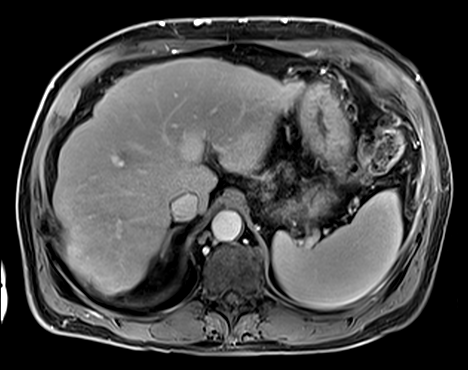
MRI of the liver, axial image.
Portal venous phase T1 with fat suppression.
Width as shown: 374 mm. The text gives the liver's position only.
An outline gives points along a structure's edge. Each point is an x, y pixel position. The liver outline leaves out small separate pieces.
The outline of the liver runs through (189, 60) (221, 62) (249, 72) (259, 78) (264, 78) (283, 88) (299, 83) (304, 83) (304, 88) (300, 97) (294, 102) (292, 111) (282, 110) (279, 112) (279, 116) (273, 124) (269, 148) (261, 156) (254, 169) (243, 172) (227, 169) (222, 163) (219, 148) (212, 141) (207, 140) (202, 145) (199, 162) (215, 178) (214, 185) (206, 193) (205, 212) (201, 214) (198, 212) (200, 197) (195, 192) (172, 196) (169, 200) (171, 220) (147, 258) (141, 273) (135, 280) (125, 286) (112, 291) (104, 291) (95, 286) (74, 266) (63, 241) (63, 225) (54, 203) (60, 183) (60, 157) (68, 140) (84, 124) (94, 119) (102, 99) (115, 86) (153, 66) (187, 62).